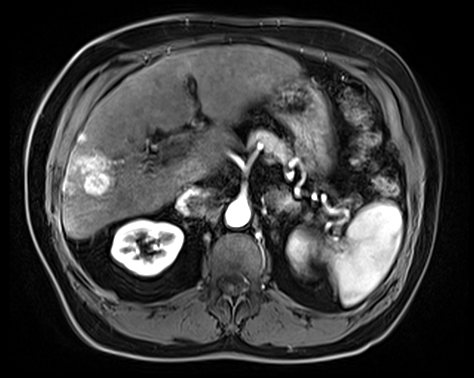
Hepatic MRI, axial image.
T1 fat-sat after contrast, arterial phase.
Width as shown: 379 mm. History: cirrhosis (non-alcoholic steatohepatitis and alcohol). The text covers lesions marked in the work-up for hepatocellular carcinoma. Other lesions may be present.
FINDINGS: This image shows a 63 mm lesion in segments 5, 6, 7 and 8. It shows arterial phase hyperenhancement.
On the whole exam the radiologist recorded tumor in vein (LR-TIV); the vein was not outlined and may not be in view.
IMPRESSION: Biopsy showed hepatocellular carcinoma.